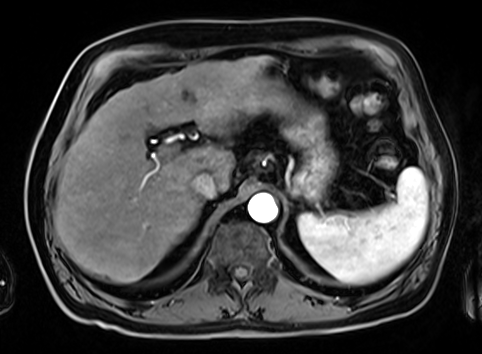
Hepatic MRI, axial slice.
T1 fat-sat after contrast, arterial phase.
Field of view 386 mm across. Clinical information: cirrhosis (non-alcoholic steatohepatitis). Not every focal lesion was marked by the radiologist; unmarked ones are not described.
Findings: This image shows a 10 mm nodule in segment 3. It shows faint arterial phase hyperenhancement. It is cut away from its widest part here.
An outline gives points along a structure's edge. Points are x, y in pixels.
The outline of the nodule runs through 201,88 205,91 204,95 198,94 198,90.